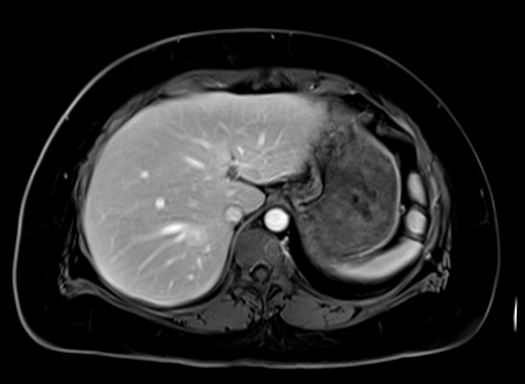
MRI of the liver, transverse image.
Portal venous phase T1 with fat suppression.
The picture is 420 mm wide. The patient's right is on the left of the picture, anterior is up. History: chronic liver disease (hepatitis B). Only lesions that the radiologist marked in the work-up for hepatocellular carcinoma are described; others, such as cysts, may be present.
Description: There is an observation of 21 mm in segment 7. It is brighter than the liver in the portal venous phase and has no enhancing capsule. The radiologist also recorded washout in the portal venous phase, which is hard to see on this image.
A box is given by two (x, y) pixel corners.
Bounding box of the observation: (185, 225)-(206, 245).
Impression: Reading of the full exam: LI-RADS LR-5. Biopsy: well differentiated hepatocellular carcinoma.